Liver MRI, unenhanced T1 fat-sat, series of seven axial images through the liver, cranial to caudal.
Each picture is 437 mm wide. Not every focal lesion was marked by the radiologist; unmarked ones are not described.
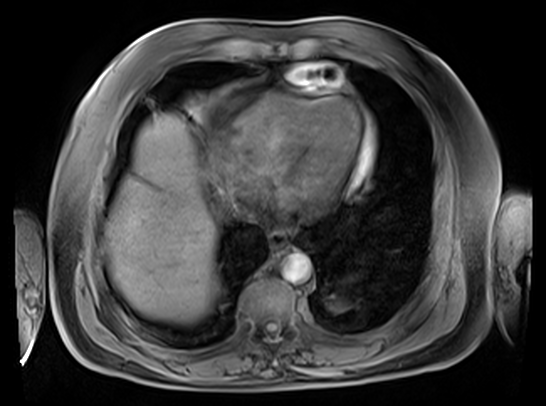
Image 1 of 7
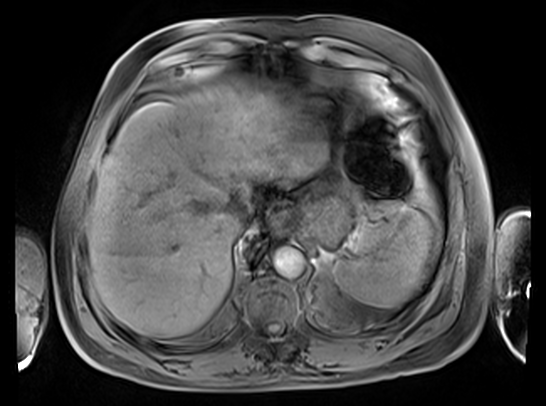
Image 2 of 7
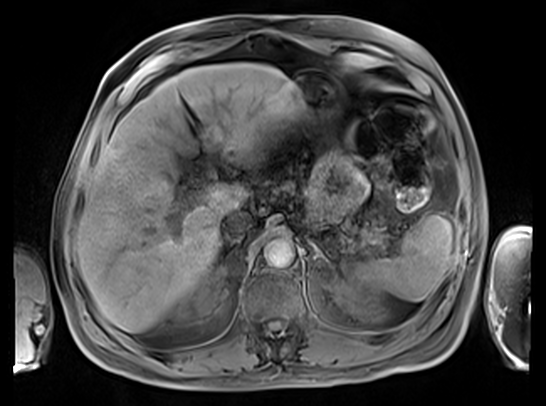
Image 3 of 7
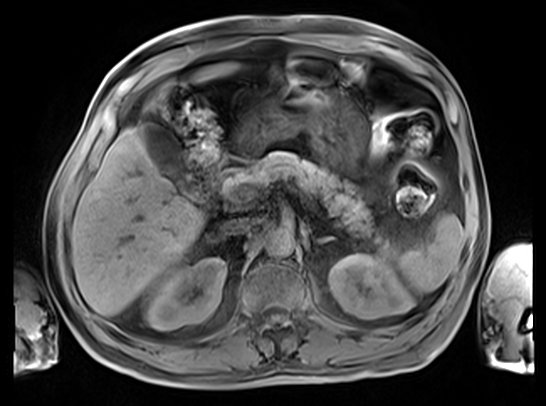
Image 4 of 7
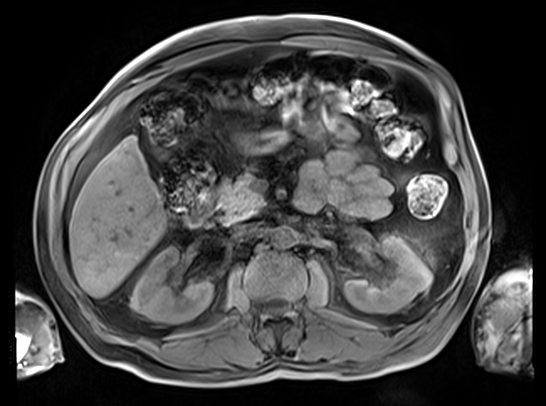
Image 5 of 7
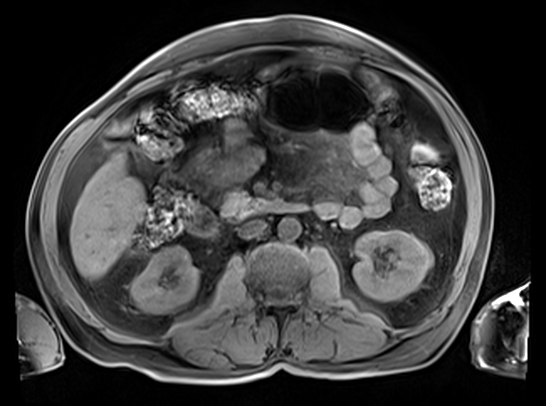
Image 6 of 7
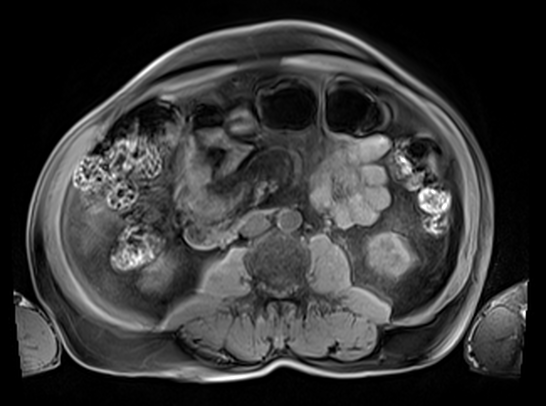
Image 7 of 7
No HCC was found on this exam. The liver is cirrhotic.